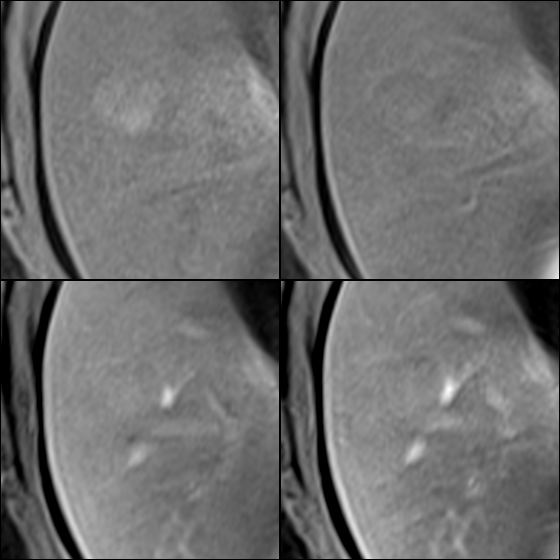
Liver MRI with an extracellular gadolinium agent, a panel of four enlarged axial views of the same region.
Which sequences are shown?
Top row, left to right: pre-contrast T1; arterial phase. Bottom row: portal venous phase; delayed phase.
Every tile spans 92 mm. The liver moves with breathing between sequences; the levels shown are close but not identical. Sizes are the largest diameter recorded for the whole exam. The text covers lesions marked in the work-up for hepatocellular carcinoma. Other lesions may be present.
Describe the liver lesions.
There is a 24 mm segment V observation. It is slightly brighter than the liver on pre-contrast T1. It cannot be told from the liver in the arterial phase, in the portal venous phase or in the delayed phase.
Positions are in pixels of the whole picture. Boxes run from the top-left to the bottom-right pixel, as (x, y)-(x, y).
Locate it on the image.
Position of the observation on the pre-contrast T1 tile: (91, 71)-(159, 133).
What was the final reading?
Observation of 24 mm in segment V. LR-3, intermediate probability of malignancy. The radiologist's working diagnosis was a dysplastic nodule.